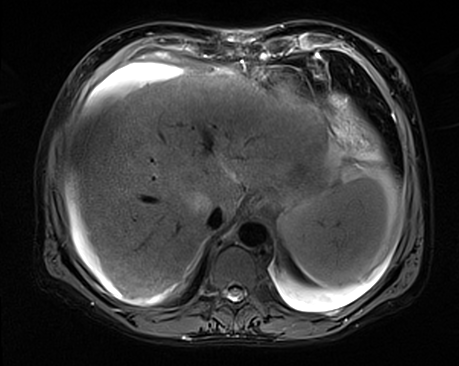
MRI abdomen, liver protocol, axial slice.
T2 fat-sat.
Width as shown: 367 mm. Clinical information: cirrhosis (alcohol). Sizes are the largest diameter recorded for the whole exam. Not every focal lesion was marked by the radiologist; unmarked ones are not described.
Lesion of 28 mm in segment VIII. It is slightly brighter than the liver on T2.